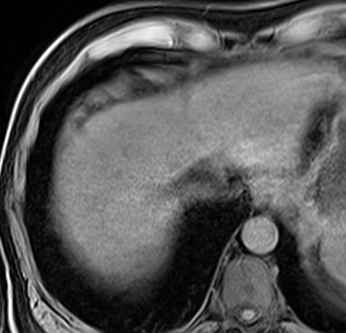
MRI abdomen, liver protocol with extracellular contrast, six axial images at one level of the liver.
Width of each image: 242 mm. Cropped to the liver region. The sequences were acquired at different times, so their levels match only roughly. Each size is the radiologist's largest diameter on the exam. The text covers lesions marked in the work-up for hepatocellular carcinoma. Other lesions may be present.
Image 1 of 6: Unenhanced T1 fat-sat.
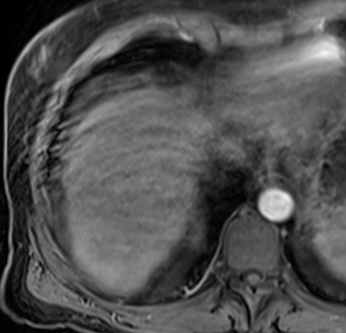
Image 2 of 6: T1 fat-sat after contrast, arterial phase.
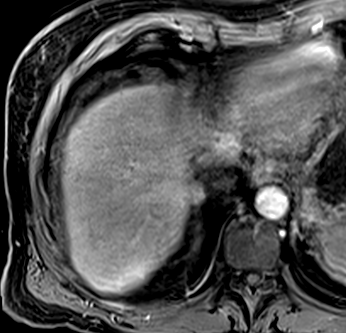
Image 3 of 6: T1 fat-sat after contrast, portal venous phase.
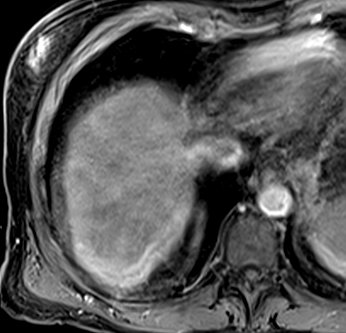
Image 4 of 6: T1 fat-sat after contrast, delayed phase.
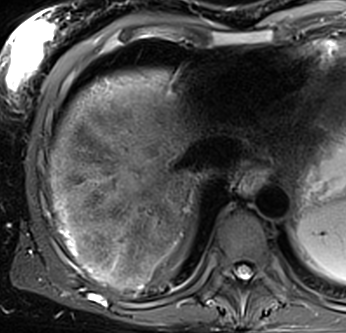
Image 5 of 6: Fat-suppressed T2.
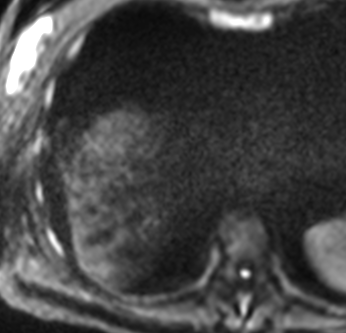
Image 6 of 6: DWI at high b-value (b = 800).
Conclusion: No hepatocellular carcinoma was diagnosed in this patient. The liver is cirrhotic.